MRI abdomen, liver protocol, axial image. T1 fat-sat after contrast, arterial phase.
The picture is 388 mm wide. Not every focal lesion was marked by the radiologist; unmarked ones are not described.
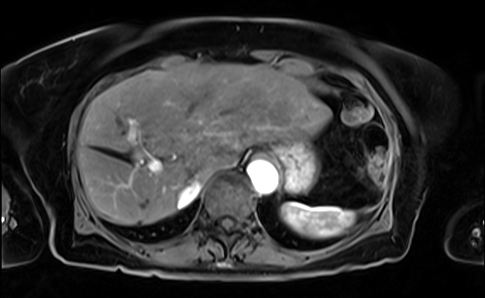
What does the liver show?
This patient had no HCC. Chronic liver disease without cirrhosis.